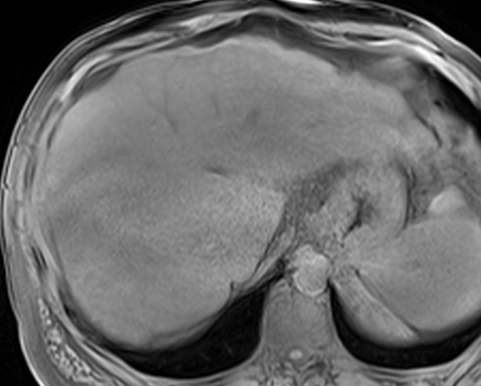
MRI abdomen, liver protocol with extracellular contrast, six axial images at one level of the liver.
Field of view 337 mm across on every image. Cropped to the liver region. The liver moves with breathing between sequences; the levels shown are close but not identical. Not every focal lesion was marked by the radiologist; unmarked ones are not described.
(1/6) Pre-contrast T1 with fat suppression.
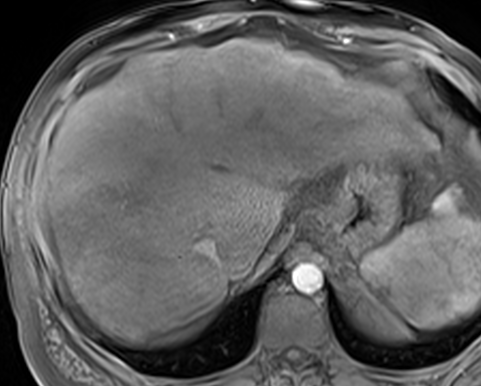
(2/6) Fat-suppressed T1, arterial phase.
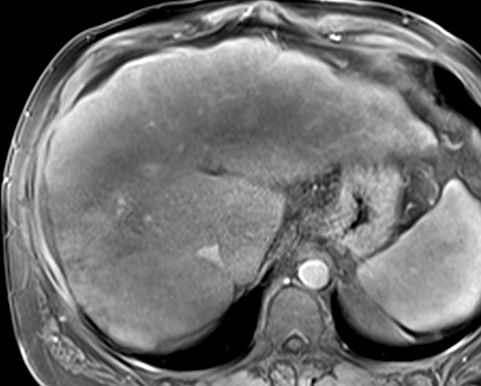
(3/6) Fat-suppressed T1, portal venous phase.
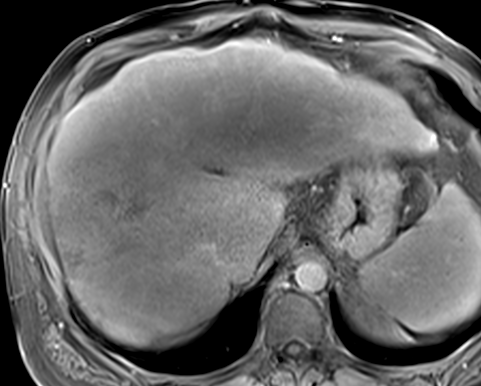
(4/6) Fat-suppressed T1, delayed phase.
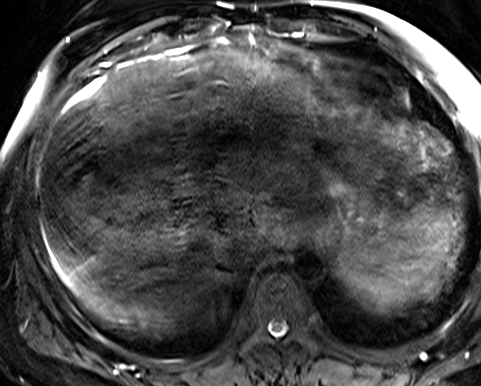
(5/6) T2 fat-sat.
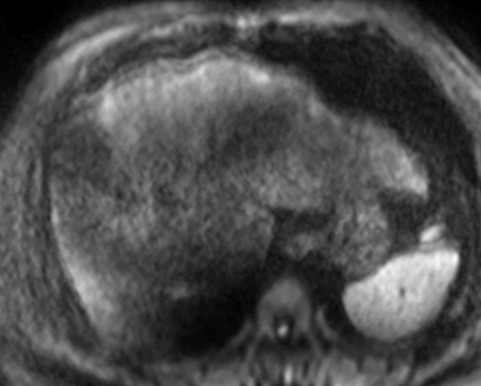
(6/6) Diffusion-weighted, high b-value (b = 600 s/mm²).
This patient had no HCC. Known cirrhosis.